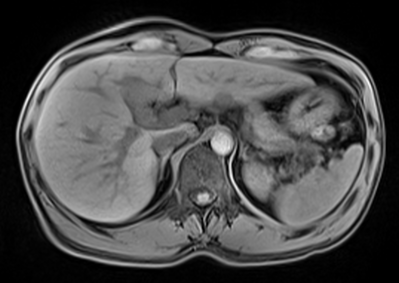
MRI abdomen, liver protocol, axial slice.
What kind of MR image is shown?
Pre-contrast T1 with fat suppression.
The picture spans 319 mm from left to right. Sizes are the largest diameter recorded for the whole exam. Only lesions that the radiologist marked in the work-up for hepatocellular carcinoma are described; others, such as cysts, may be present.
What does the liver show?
There is an 18 mm segment III nodule. It is hypointense on pre-contrast T1.
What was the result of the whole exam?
With all sequences, the radiologist's category is LI-RADS LR-5. Biopsy: moderately differentiated hepatocellular carcinoma.